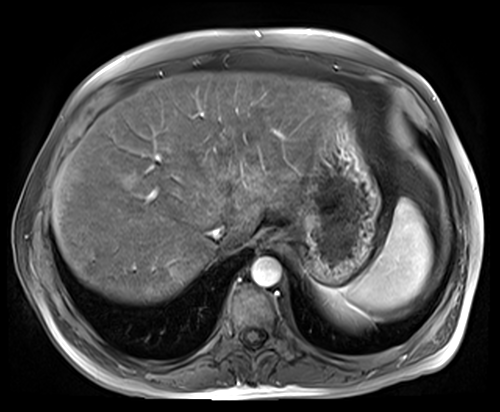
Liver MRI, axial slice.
Arterial phase T1 with fat suppression.
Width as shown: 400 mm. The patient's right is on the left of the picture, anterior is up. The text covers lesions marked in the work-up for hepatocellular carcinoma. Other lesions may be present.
Findings: 17 mm nodule in segment 8. It is hyperenhancing in the arterial phase. This slice passes off its center.
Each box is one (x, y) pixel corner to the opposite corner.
Bounding box of the nodule: (124, 176) to (136, 187).
Conclusion: On the whole exam it was read as LR-3 (intermediate probability of malignancy). Recorded as a presumed dysplastic nodule; not diagnosed as HCC.